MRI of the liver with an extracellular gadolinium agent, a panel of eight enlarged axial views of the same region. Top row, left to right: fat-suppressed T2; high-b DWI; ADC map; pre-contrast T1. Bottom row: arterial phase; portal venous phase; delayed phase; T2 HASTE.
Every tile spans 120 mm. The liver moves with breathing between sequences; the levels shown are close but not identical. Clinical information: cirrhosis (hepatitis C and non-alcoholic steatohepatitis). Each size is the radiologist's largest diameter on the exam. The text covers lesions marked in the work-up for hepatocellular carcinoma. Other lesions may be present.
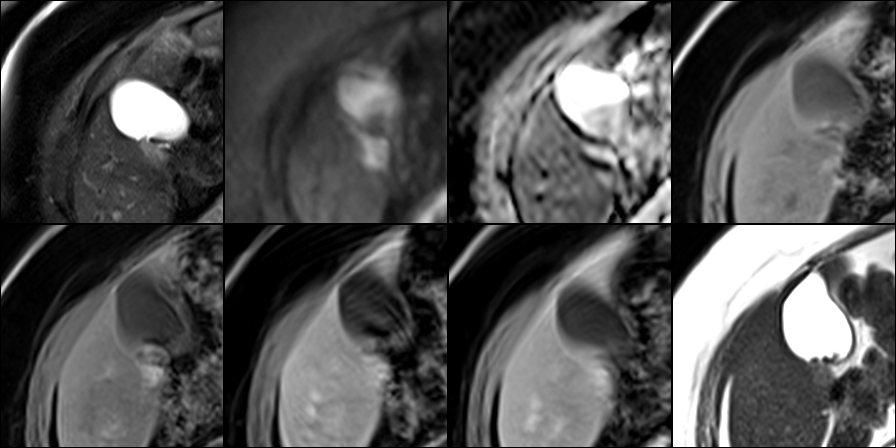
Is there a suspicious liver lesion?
There is an 18 mm observation in segment V. It is mildly hyperintense on T2. It is hyperintense on high b-value diffusion. It is darker than the liver on pre-contrast T1. It enhances more than the liver in the arterial phase. It remains hyperintense to the liver in the portal venous phase without washout and has no enhancing capsule. It is brighter than the liver in the delayed phase. These views pass off its widest part.
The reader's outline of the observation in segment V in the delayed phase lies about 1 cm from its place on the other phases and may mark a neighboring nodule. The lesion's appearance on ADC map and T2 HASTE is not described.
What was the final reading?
18 mm segment V observation. Major LI-RADS features recorded: arterial phase hyperenhancement and washout. LR-5, definitely HCC. HCC by imaging criteria.